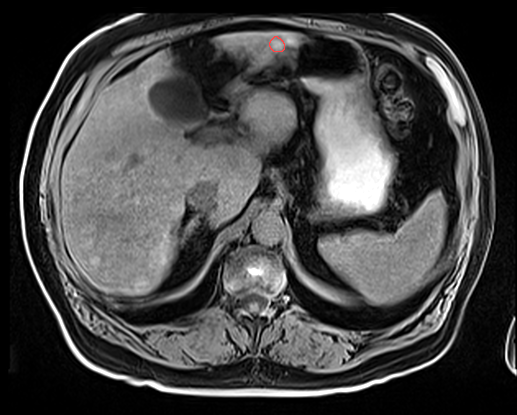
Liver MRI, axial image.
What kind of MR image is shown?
Unenhanced T1 fat-sat.
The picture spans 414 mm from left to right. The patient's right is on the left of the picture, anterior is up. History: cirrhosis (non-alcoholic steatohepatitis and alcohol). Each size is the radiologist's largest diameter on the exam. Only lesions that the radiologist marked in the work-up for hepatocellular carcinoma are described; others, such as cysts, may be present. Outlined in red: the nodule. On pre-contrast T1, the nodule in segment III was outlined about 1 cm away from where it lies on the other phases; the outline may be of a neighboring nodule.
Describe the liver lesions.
Nodule in segment III. It is brighter than the liver on pre-contrast T1.